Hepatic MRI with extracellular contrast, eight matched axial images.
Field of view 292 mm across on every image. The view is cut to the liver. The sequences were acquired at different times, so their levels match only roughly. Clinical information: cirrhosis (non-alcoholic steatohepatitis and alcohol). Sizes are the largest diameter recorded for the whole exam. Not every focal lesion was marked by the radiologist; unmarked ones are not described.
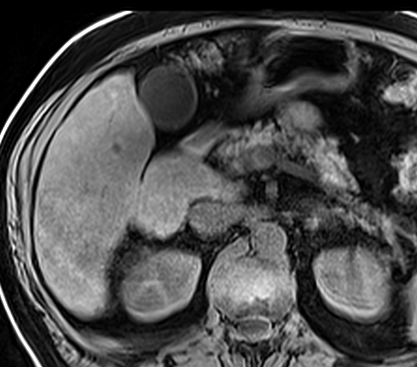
1. Pre-contrast T1 with fat suppression. The 12 mm lesion in segment VI has no correlate on pre-contrast T1.
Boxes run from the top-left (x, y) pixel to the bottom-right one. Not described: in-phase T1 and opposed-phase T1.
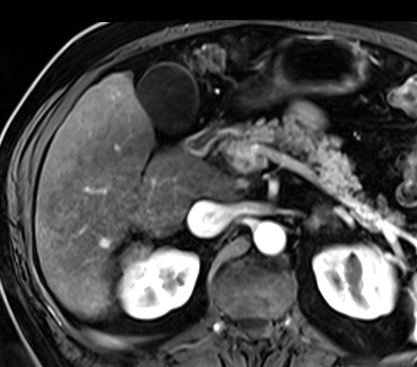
2. Fat-suppressed T1, arterial phase. The lesion is hyperenhancing in the arterial phase. Position of the lesion: (99, 237) to (110, 249).
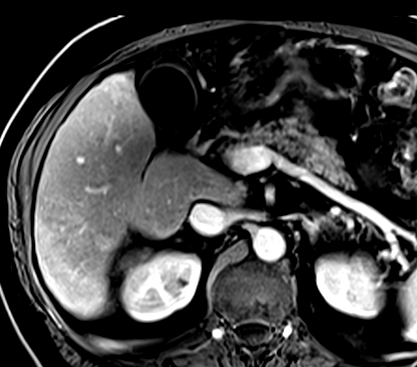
3. Fat-suppressed T1, portal venous phase. The lesion is about isointense to the liver in the portal venous phase and has no enhancing capsule. Position of the lesion: (95, 235) to (109, 247).
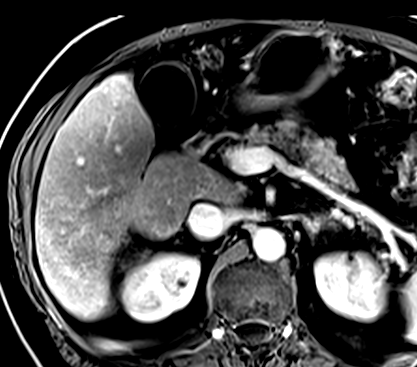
4. T1 fat-sat after contrast, delayed phase. The lesion has nearly the same signal as the liver in the delayed phase. The lesion lies within (99, 237) to (111, 252).
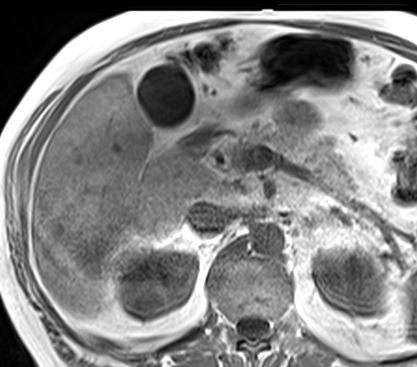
5. In-phase T1.
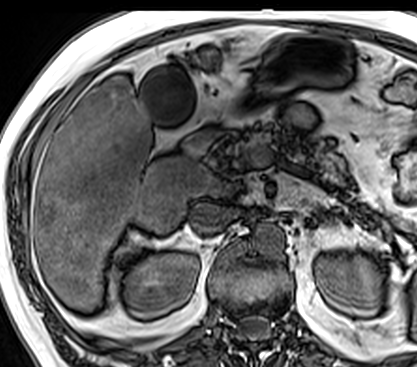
6. T1 out-of-phase.
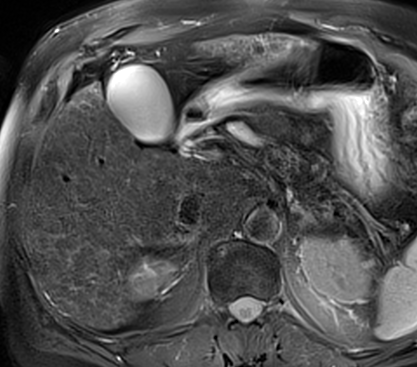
7. Fat-suppressed T2. The lesion is slightly brighter than the liver on T2. Position of the lesion: (99, 250) to (108, 260).
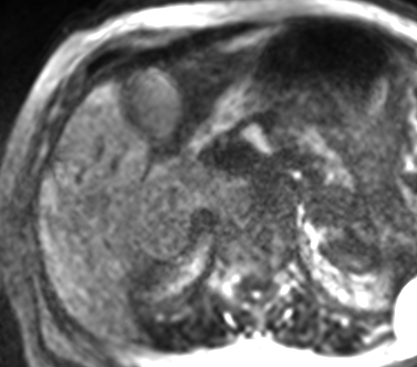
8. DWI at high b-value (b = 800 s/mm²). The lesion is not visible on high b-value diffusion.
Washout was recorded for this lesion and is subtle at most on these images. Major LI-RADS features recorded: arterial phase hyperenhancement and washout. LI-RADS category LR-5 (definitely HCC). HCC by imaging criteria.